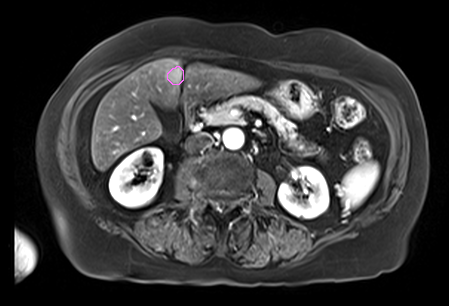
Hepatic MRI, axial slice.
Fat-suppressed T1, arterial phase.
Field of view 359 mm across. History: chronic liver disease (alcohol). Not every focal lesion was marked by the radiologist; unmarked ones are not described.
Description: 1.4 cm observation in segment 4. It enhances more than the liver in the arterial phase.
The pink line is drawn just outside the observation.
Impression: On the whole exam it was read as LI-RADS LR-5. Biopsy showed well differentiated hepatocellular carcinoma.